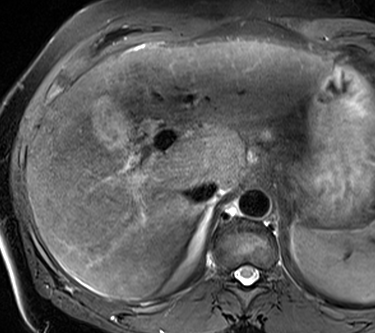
Liver MRI with gadolinium, six matched axial images.
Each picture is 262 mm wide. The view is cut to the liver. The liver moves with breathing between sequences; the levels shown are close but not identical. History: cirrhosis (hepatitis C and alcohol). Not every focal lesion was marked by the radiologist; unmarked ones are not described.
Image 1 of 6: Fat-suppressed T2.
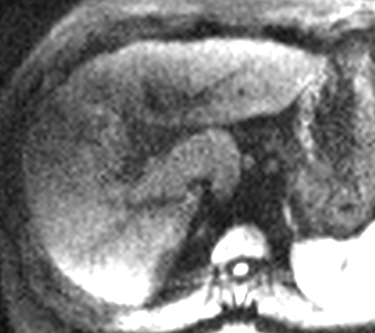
Image 2 of 6: DWI at high b-value, b600. The lesion of 11 mm in segment VI has no correlate on high b-value diffusion.
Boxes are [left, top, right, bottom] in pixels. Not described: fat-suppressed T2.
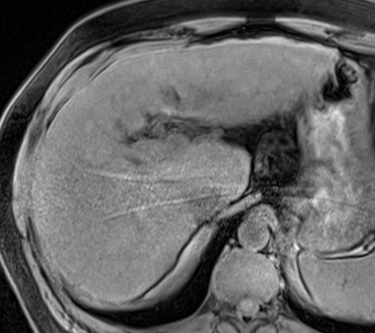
Image 3 of 6: Fat-suppressed T1 before contrast. The lesion in segment VI is about isointense to the liver on pre-contrast T1. Bounding box of the lesion in segment VI: [131, 211, 144, 225].
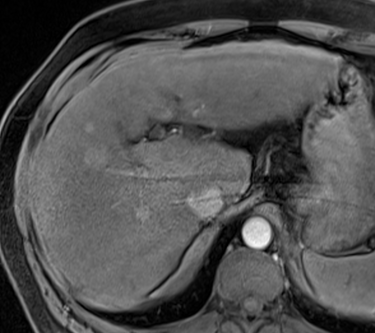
Image 4 of 6: Arterial phase T1 with fat suppression. The lesion in segment VI is hyperenhancing in the arterial phase. Position of the lesion in segment VI: [137, 207, 149, 221].
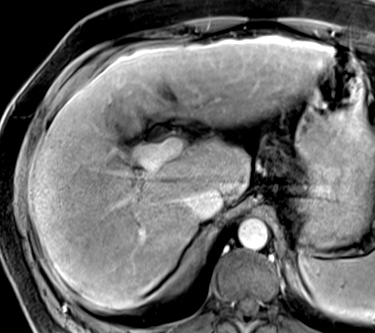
Image 5 of 6: T1 fat-sat after contrast, portal venous phase. The lesion in segment VI has no correlate in the portal venous phase.
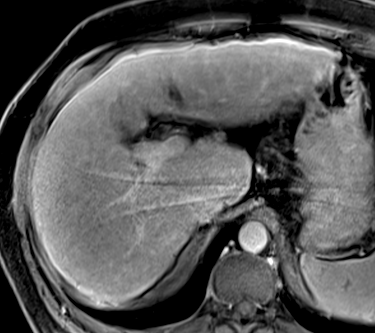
Image 6 of 6: Delayed phase T1 with fat suppression. The lesion in segment VI has no correlate in the delayed phase.
LR-3, intermediate probability of malignancy. The radiologist's working diagnosis was a dysplastic nodule. Another marked finding is a lesion in segment VIII (LR-5, HCC by imaging). Another marked finding is a segment V lesion (LR-3, presumed dysplastic nodule).